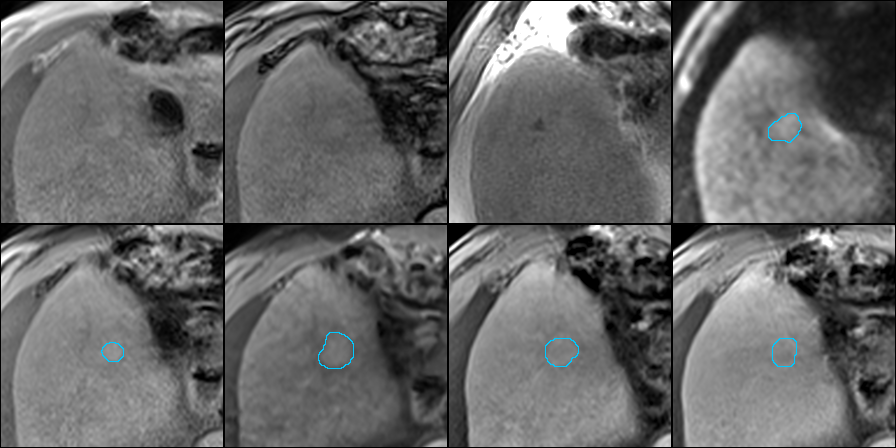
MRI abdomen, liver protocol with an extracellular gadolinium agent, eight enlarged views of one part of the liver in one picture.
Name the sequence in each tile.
Top row, left to right: in-phase T1; opposed-phase T1; fat-suppressed T2; high-b DWI. Bottom row: pre-contrast T1; arterial phase; portal venous phase; delayed phase.
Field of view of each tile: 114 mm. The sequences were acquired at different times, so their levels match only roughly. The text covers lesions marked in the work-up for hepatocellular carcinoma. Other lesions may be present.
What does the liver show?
A 1.8 cm segment V lesion is seen. It is slightly brighter than the liver on high b-value diffusion. It is mildly hyperintense on pre-contrast T1. It is hyperintense in the arterial phase. It is about isointense to the liver in the portal venous phase. It shows washout in the delayed phase. It is not visible on T2. The radiologist also recorded an enhancing capsule.
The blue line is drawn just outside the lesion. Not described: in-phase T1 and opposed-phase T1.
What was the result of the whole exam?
Lesion of 1.8 cm in segment V. LR-5 (definitely HCC). HCC by imaging criteria.